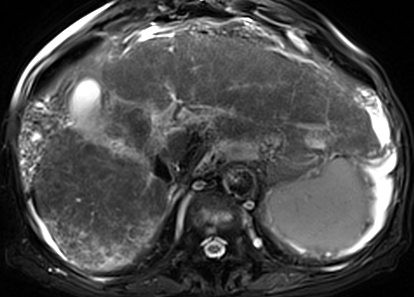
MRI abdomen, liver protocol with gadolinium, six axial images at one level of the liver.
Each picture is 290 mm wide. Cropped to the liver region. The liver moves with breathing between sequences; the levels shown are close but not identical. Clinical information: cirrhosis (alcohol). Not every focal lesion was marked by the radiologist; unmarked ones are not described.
(1/6) T2 fat-sat.
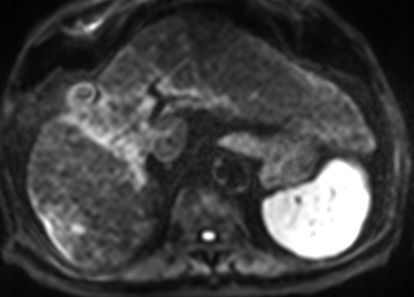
(2/6) Diffusion-weighted, high b-value, b800. A 13 mm segment VII nodule is hyperintense on high b-value diffusion.
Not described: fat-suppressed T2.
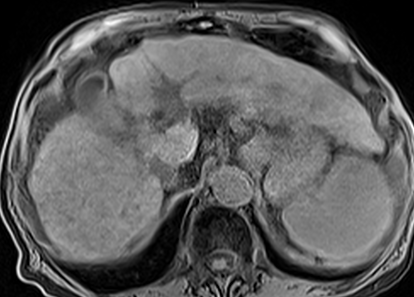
(3/6) Pre-contrast T1 with fat suppression. The nodule cannot be told from the liver on pre-contrast T1.
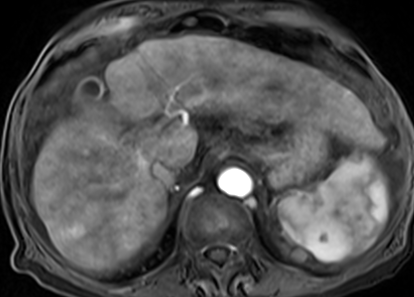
(4/6) Fat-suppressed T1, arterial phase. The nodule is hyperenhancing in the arterial phase.
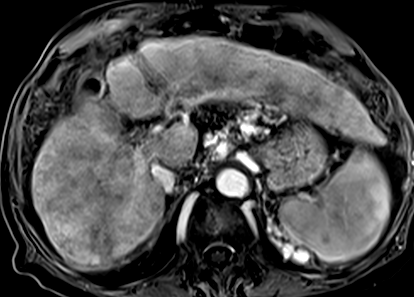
(5/6) Portal venous phase T1 with fat suppression. The nodule stays brighter than the liver in the portal venous phase (no washout) and has no enhancing capsule.
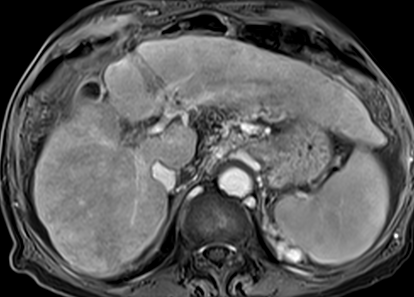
(6/6) Delayed phase T1 with fat suppression. The nodule shows subtle washout in the delayed phase.
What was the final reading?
13 mm nodule in segment VII. Major features: arterial phase hyperenhancement and washout. LR-5, definitely HCC. Biopsy: moderately differentiated hepatocellular carcinoma.